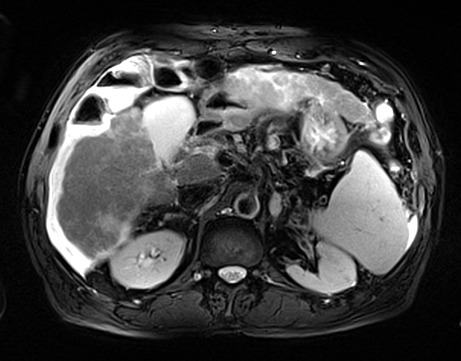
MRI of the liver, transverse image.
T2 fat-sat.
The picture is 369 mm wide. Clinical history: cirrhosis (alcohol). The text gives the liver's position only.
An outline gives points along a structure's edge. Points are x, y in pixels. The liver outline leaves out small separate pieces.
The liver's border passes through (130, 109) (137, 109) (139, 111) (139, 123) (145, 133) (146, 143) (148, 145) (152, 161) (159, 169) (174, 170) (193, 158) (204, 156) (212, 164) (213, 171) (207, 177) (199, 180) (186, 181) (184, 183) (179, 182) (175, 187) (174, 195) (168, 201) (157, 204) (146, 204) (140, 200) (134, 201) (128, 210) (119, 234) (114, 242) (106, 247) (99, 247) (93, 253) (90, 253) (71, 239) (60, 221) (59, 207) (65, 195) (65, 172) (74, 155) (74, 148) (81, 141) (84, 141) (85, 138) (93, 138) (100, 134) (108, 128) (112, 117). Another part of it: (245, 70) (272, 74) (294, 73) (302, 76) (314, 76) (330, 83) (335, 83) (356, 100) (367, 106) (369, 110) (368, 113) (372, 118) (369, 121) (350, 120) (339, 111) (329, 110) (314, 96) (302, 101) (297, 101) (293, 108) (285, 109) (273, 107) (271, 105) (252, 105) (246, 102) (233, 102) (225, 91) (225, 82) (228, 76).